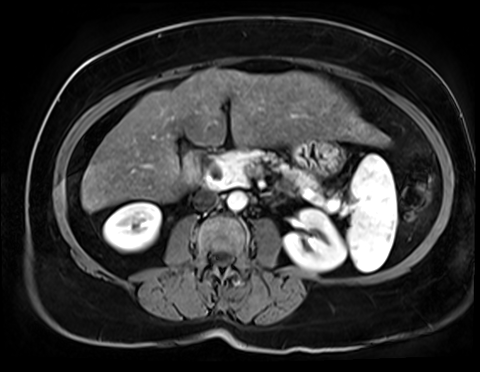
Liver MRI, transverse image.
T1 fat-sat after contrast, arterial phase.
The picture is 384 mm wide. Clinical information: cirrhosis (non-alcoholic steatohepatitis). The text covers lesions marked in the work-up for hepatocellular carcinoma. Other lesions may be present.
Summary: No hepatocellular carcinoma was diagnosed in this patient.